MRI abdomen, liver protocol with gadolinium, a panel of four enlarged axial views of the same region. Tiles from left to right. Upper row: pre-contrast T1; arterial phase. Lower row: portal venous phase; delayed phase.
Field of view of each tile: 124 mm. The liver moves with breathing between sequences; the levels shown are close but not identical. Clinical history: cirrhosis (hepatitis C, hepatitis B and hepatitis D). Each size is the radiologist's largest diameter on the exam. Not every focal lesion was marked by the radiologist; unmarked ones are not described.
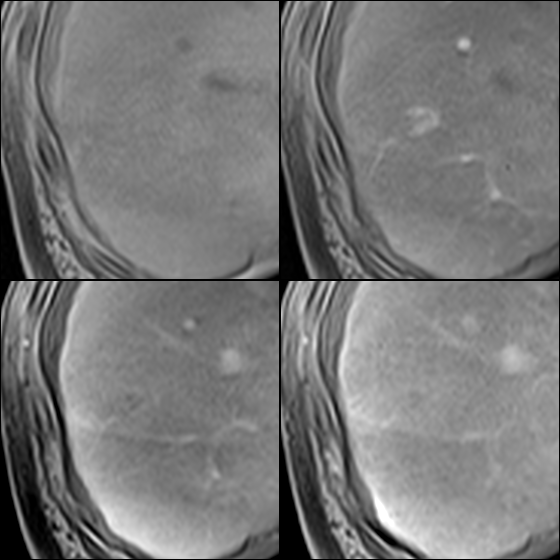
Description: This image shows an 18 mm segment 7 lesion. It is hyperenhancing in the arterial phase. It shows subtle washout in the portal venous phase. It shows subtle washout in the delayed phase. It is not visible on pre-contrast T1. The radiologist also recorded an enhancing capsule.
Conclusion: 18 mm segment 7 lesion. Major features: arterial phase hyperenhancement, washout and an enhancing capsule. LR-5 (definitely HCC). HCC by imaging criteria.